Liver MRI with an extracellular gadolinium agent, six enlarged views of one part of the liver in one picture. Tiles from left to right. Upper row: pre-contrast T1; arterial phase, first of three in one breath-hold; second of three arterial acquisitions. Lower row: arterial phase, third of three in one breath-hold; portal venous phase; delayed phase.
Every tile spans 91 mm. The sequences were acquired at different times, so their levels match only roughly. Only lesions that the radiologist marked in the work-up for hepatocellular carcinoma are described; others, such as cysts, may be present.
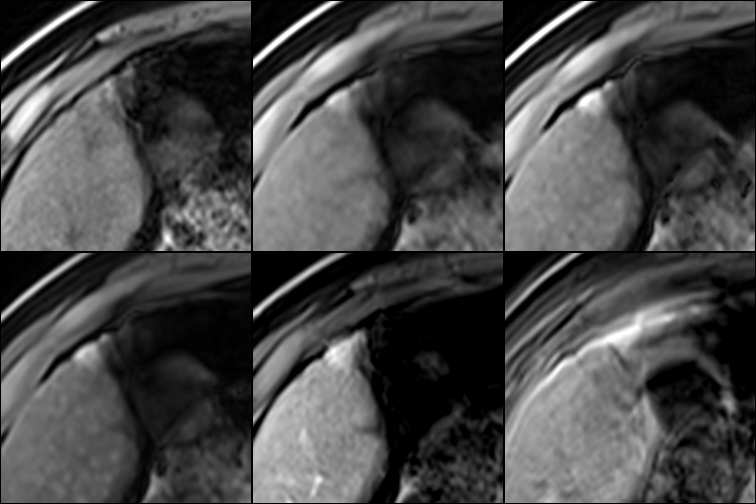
- Findings: There is a lesion of 12 mm in segment V. It shows arterial phase hyperenhancement. It is brighter than the liver in the portal venous phase and has no enhancing capsule. It is brighter than the liver in the delayed phase. It is not visible on pre-contrast T1. The radiologist also recorded washout in the portal venous phase, which is hard to see on these views.
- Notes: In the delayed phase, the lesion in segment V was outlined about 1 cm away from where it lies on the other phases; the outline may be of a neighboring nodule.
- Impression: 12 mm segment V lesion. Major LI-RADS features recorded: arterial phase hyperenhancement and washout. LR-5 (definitely HCC). HCC by imaging criteria.